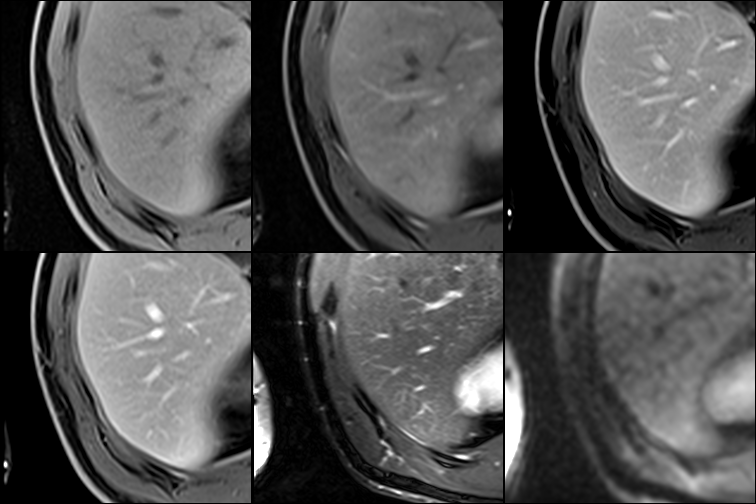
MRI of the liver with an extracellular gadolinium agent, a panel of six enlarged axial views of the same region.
Top row, left to right: pre-contrast T1; arterial phase; portal venous phase. Bottom row: delayed phase; fat-suppressed T2; high-b DWI.
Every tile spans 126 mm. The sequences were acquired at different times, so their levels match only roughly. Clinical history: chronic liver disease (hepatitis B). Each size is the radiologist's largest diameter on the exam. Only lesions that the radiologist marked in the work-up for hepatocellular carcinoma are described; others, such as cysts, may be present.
Conclusion: This patient had no HCC.